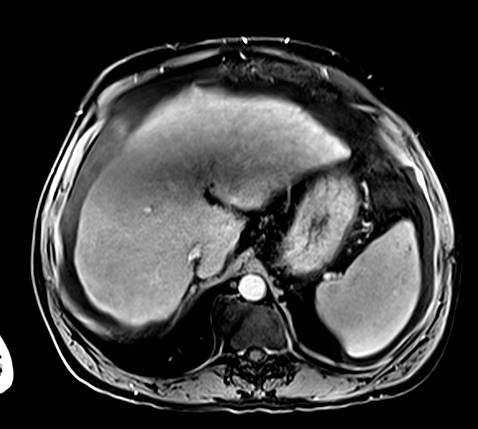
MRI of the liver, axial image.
T1 fat-sat after contrast, portal venous phase.
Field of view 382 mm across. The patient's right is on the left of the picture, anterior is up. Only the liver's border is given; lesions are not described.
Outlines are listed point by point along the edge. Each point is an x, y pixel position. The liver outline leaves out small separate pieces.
Liver outline: (224, 102) (265, 102) (267, 104) (289, 105) (305, 115) (322, 133) (339, 143) (347, 153) (336, 155) (323, 163) (309, 167) (298, 177) (289, 177) (260, 206) (242, 206) (223, 199) (214, 193) (217, 188) (217, 181) (214, 178) (209, 178) (201, 186) (201, 196) (217, 209) (242, 221) (240, 228) (222, 256) (219, 267) (206, 275) (199, 273) (202, 245) (196, 239) (188, 247) (185, 255) (190, 267) (190, 277) (181, 293) (165, 313) (145, 319) (133, 319) (105, 309) (89, 295) (77, 263) (79, 230) (97, 185) (112, 165) (128, 150) (133, 137) (148, 122) (171, 109) (183, 105) (222, 104).